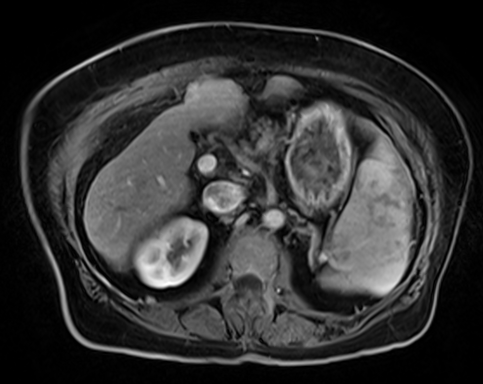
MRI abdomen, liver protocol, transverse image.
Fat-suppressed T1, arterial phase.
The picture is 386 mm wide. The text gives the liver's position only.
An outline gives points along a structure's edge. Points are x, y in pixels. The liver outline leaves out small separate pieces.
Liver outline: (208, 82) (229, 84) (235, 89) (237, 108) (234, 114) (228, 121) (200, 122) (191, 125) (186, 129) (185, 139) (191, 149) (191, 155) (182, 172) (186, 181) (185, 195) (181, 201) (137, 233) (129, 245) (122, 263) (114, 261) (92, 238) (88, 230) (88, 202) (95, 181) (107, 167) (126, 153) (155, 121) (170, 111) (182, 108) (195, 91).